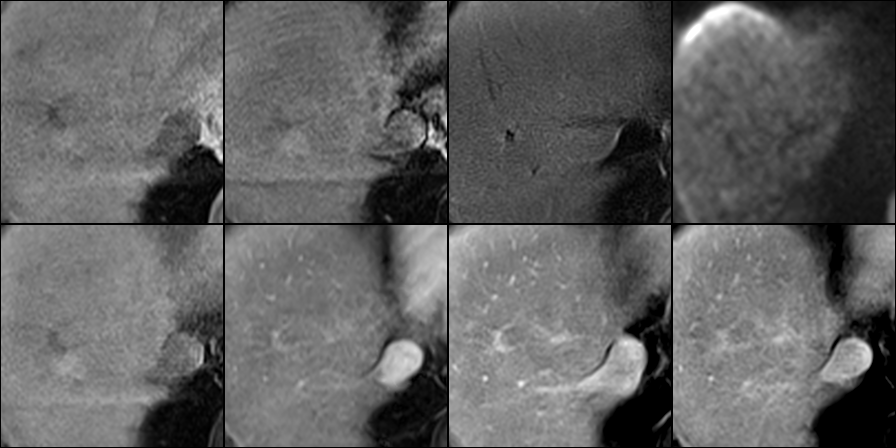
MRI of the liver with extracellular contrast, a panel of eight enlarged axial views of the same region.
Top row, left to right: in-phase T1; opposed-phase T1; fat-suppressed T2; high-b DWI. Bottom row: pre-contrast T1; arterial phase; portal venous phase; delayed phase.
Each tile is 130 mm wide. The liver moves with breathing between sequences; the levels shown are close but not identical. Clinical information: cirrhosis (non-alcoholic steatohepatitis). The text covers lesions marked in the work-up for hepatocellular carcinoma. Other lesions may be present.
Reading: A lesion of 2.6 cm in segment 8 is seen. It is hyperintense on pre-contrast T1. It is about isointense to the liver in the arterial phase. It shows no washout in the portal venous phase and shows no capsule. It has no correlate on T2, on high b-value diffusion or in the delayed phase. The radiologist also recorded arterial phase hyperenhancement, which is hard to see on these views. It is cut away from its widest part on these views.
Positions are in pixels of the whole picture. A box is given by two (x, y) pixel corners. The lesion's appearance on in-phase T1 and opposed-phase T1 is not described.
On the pre-contrast T1 tile, the lesion lies within (53, 355)-(83, 378). Position of the lesion on the portal venous phase tile: (499, 355)-(533, 378).
Impression: Lesion of 2.6 cm in segment 8. LR-3 (intermediate probability of malignancy). The major features alone would give LR-4; the radiologist chose one step lower. The radiologist's working diagnosis was a dysplastic nodule.